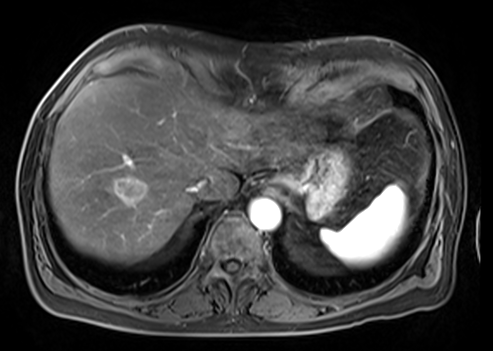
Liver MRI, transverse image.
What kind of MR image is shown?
Arterial phase T1 with fat suppression.
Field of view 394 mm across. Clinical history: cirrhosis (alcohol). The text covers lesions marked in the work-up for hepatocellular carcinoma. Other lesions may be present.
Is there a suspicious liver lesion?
There is an observation of 30 mm in segment VII. It enhances more than the liver in the arterial phase.
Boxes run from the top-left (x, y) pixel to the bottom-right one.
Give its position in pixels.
The observation lies within (116, 181) to (148, 202).
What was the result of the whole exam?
Reading of the full exam: LI-RADS category LR-5 (definitely HCC). Biopsy showed poorly differentiated hepatocellular carcinoma.